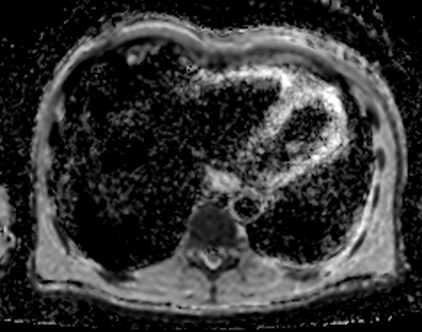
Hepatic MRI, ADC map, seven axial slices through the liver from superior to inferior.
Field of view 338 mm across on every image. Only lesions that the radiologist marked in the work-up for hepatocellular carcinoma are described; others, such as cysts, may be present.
(1/7)
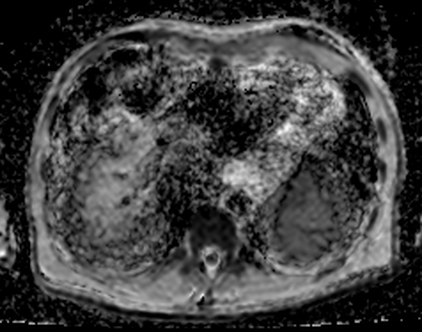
(2/7)
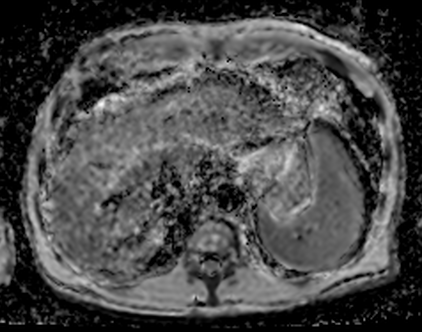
(3/7)
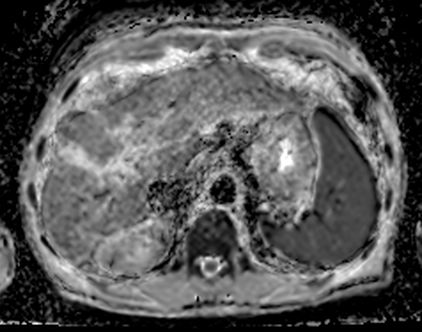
(4/7)
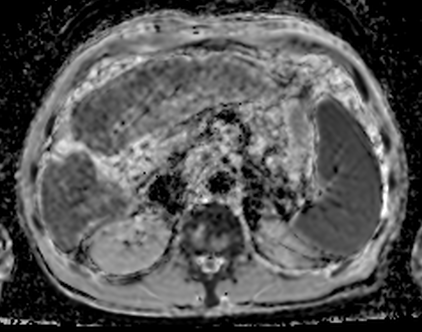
(5/7) A 29 mm nodule in segment 5 is visible on the ADC map.
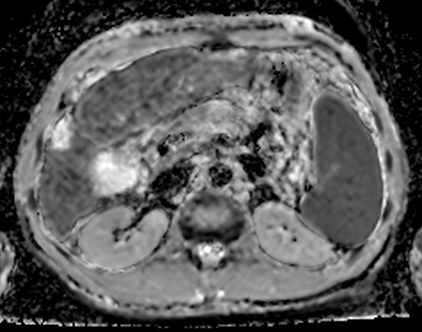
(6/7)
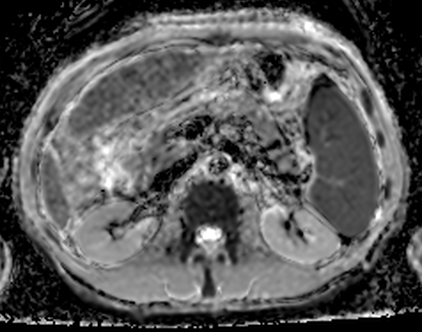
(7/7)
{"impression": "One lesion marked on this exam: nodule of 29 mm in segment 5, LR-5, biopsy-proven HCC. Recorded pattern: single tumor; Barcelona criteria: early stage. Background: cirrhosis. Background liver as recorded for the exam: extensive cirrhotic distortion, a nodular contour and varices as a sign of portal hypertension."}